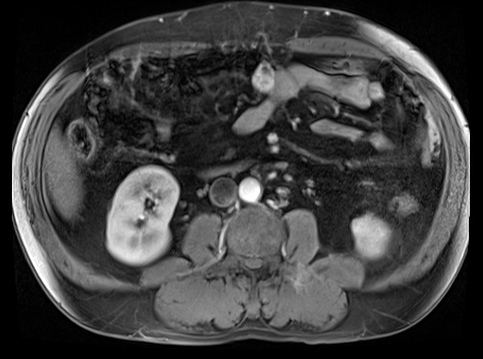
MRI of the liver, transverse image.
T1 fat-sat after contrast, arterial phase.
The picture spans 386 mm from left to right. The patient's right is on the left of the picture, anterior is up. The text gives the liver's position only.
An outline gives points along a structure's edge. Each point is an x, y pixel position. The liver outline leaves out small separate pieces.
The liver's border passes through (55, 135) (58, 135) (66, 148) (78, 180) (79, 195) (74, 215) (67, 213) (61, 208) (49, 183) (49, 157).